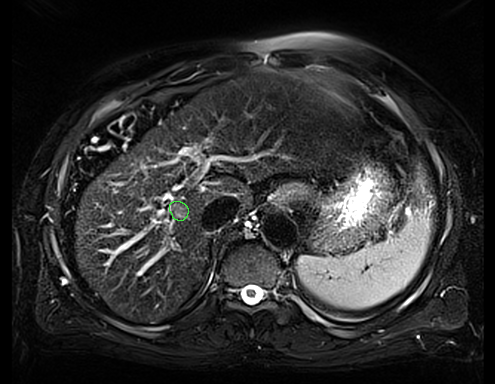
MRI abdomen, liver protocol, axial slice.
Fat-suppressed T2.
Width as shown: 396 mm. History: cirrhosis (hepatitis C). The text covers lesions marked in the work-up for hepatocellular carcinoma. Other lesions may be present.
There is a lesion of 21 mm in segment 6. It is mildly hyperintense on T2. It is cut away from its widest part here.
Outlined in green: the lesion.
On the whole exam it was read as LI-RADS LR-5. Tissue diagnosis: well differentiated HCC.